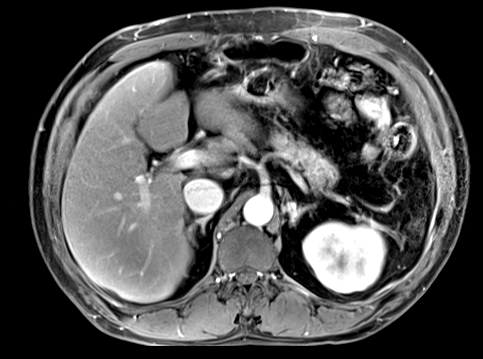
Liver MRI, transverse image.
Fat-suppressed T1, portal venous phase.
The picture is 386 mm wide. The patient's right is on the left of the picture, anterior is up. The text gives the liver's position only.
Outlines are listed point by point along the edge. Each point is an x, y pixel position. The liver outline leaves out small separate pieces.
The outline of the liver runs through 155,64 163,64 168,70 169,79 164,89 164,96 171,97 176,94 180,94 184,98 183,139 170,149 163,150 153,146 145,132 132,123 130,135 144,150 145,168 150,175 154,177 173,173 184,176 180,184 178,194 184,210 183,221 184,233 187,241 188,260 168,291 154,297 140,297 116,290 114,287 90,275 85,269 69,238 65,216 65,201 70,170 75,160 75,154 83,139 87,124 121,83 135,73.